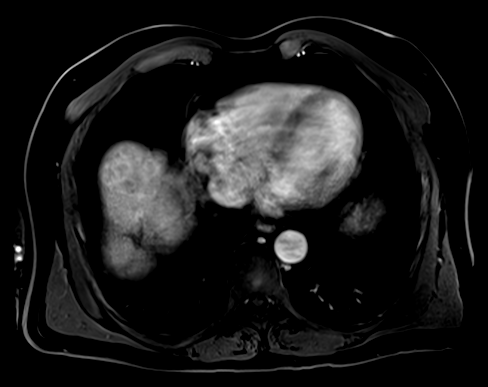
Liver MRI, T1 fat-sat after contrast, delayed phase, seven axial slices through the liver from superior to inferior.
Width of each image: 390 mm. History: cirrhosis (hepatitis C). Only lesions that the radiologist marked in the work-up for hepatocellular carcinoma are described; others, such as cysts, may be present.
1. An observation of 7.0 cm in segment 8 has nearly the same signal as the liver in the delayed phase.
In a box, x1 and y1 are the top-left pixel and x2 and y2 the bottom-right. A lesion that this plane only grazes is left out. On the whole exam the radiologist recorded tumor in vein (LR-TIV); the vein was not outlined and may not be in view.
The observation lies within x1=101 y1=147 x2=158 y2=196.
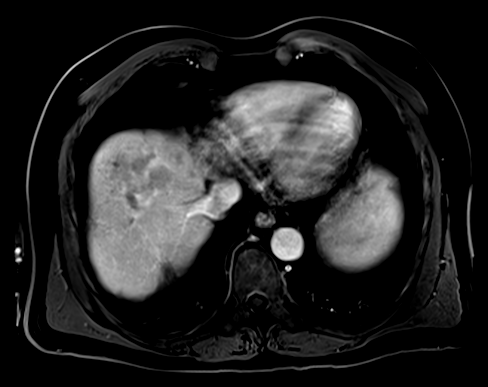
2. The observation is seen again. Bounding box of the observation: x1=99 y1=142 x2=172 y2=216.
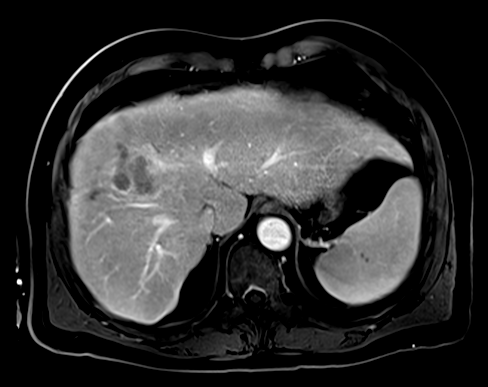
3. The observation is seen again. Bounding box of the observation: x1=110 y1=142 x2=162 y2=199.
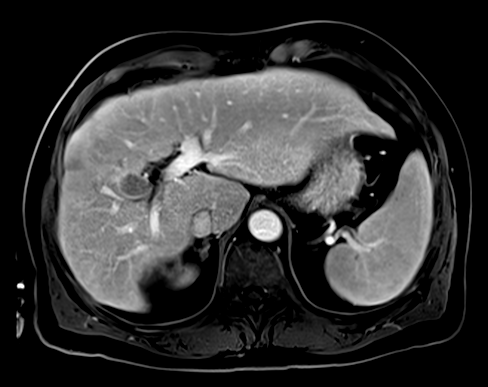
4.
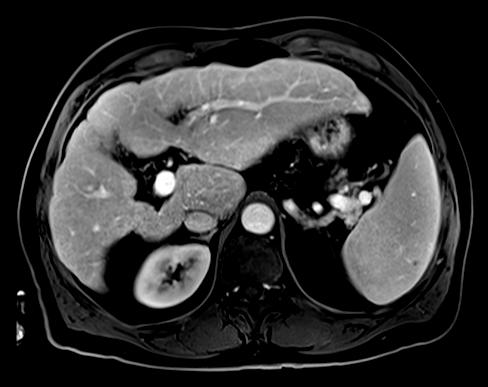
5.
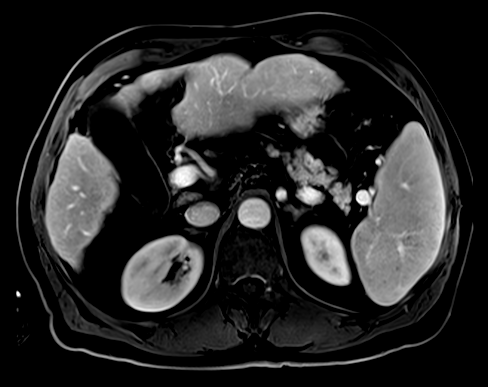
6.
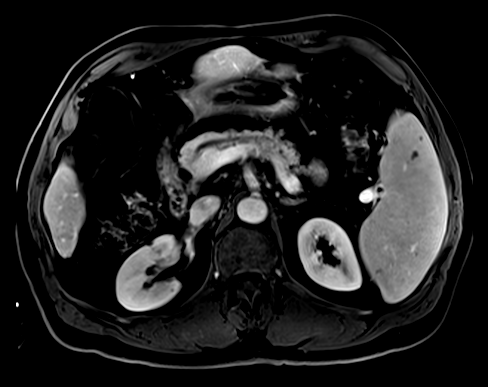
7.
One lesion marked on this exam: 7.0 cm segment 8 observation, recorded as HCC. Infiltrative tumor, beyond early stage by the Barcelona criteria. The radiologist recorded moderate cirrhotic distortion.